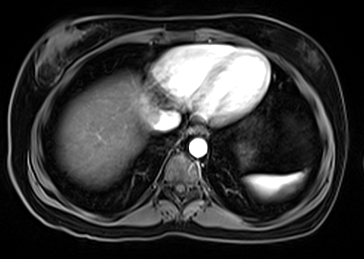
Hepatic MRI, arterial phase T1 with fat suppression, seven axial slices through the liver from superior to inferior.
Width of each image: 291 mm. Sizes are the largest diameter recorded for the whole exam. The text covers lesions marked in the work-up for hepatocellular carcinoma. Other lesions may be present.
Image 1 of 7
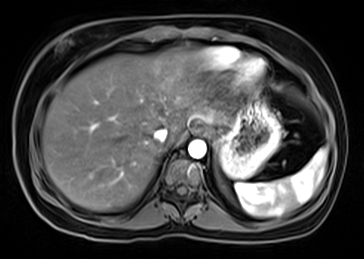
Image 2 of 7
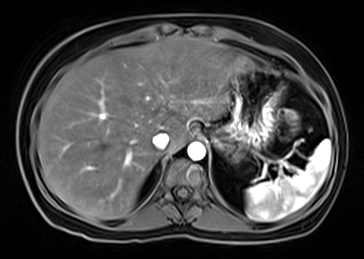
Image 3 of 7
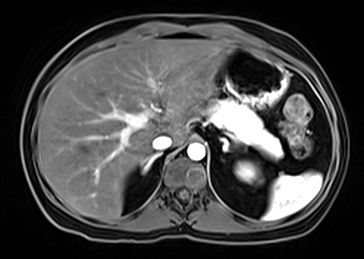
Image 4 of 7
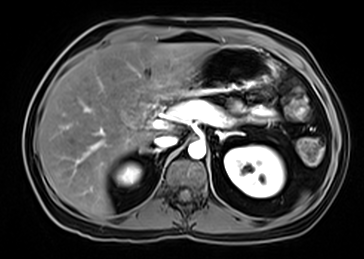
Image 5 of 7
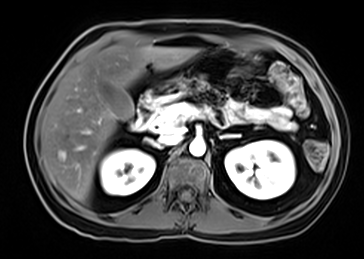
Image 6 of 7
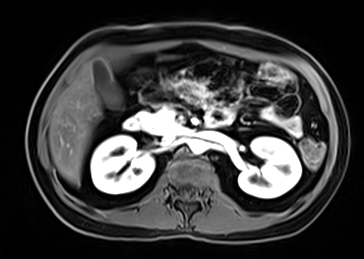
Image 7 of 7
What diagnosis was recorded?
No HCC was found on this exam. No cirrhosis was recorded.